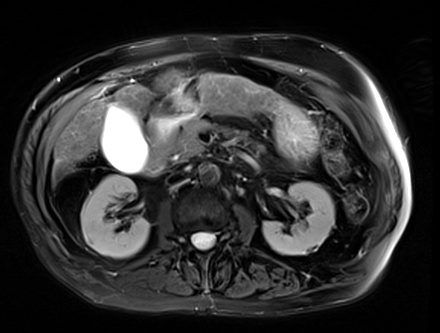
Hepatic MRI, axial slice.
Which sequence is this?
T2 fat-sat.
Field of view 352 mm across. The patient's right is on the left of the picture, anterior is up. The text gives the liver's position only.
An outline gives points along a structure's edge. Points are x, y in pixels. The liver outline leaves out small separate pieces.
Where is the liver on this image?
The liver's border passes through 203,75 222,75 224,77 243,78 255,86 272,90 278,95 278,100 271,108 261,109 250,114 212,112 206,106 200,92 200,78. Another part of it: 95,101 100,101 103,104 100,133 95,146 73,163 57,182 54,182 55,147 60,136 78,113 84,107. Another part of it: 130,86 144,87 155,96 145,108 139,111 119,104 116,100 116,94 120,90.